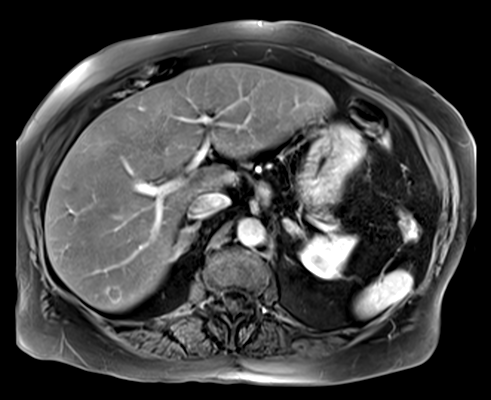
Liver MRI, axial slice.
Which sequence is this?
Fat-suppressed T1, portal venous phase.
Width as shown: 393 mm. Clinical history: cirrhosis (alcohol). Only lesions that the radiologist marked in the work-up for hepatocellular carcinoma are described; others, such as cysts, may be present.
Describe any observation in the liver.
16 mm nodule in segment VII. It is about isointense to the liver in the portal venous phase and is bordered by an enhancing capsule. Washout in the portal venous phase was recorded for this lesion and is subtle at most on this image.
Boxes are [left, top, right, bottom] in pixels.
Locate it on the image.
The nodule lies within [107, 286, 121, 303].